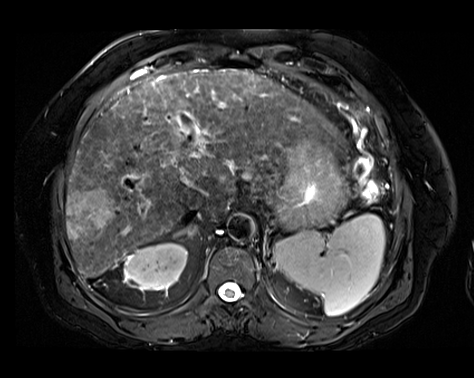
Hepatic MRI, transverse image.
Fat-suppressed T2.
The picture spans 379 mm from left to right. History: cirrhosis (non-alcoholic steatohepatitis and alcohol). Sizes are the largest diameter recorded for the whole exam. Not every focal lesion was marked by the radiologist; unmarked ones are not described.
{"findings": "A 63 mm lesion in segments 5, 6, 7 and 8 is seen. It is hyperintense on T2.",
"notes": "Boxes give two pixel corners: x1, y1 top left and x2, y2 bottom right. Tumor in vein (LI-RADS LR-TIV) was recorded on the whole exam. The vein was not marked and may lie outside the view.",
"position": "The lesion lies within x1=66 y1=190 x2=114 y2=239.", "impression": "Biopsy: hepatocellular carcinoma."}